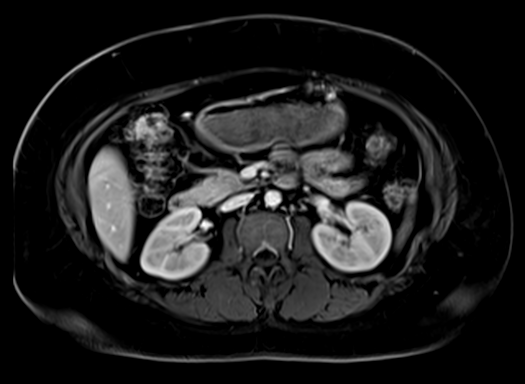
MRI abdomen, liver protocol, axial image.
Portal venous phase T1 with fat suppression.
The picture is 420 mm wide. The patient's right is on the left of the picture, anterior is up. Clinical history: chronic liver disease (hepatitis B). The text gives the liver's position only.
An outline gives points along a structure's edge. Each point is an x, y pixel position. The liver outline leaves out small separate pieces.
The outline of the liver runs through (111, 149) (115, 151) (122, 164) (129, 190) (130, 248) (129, 256) (127, 258) (114, 257) (100, 240) (92, 222) (92, 215) (89, 207) (90, 166) (103, 153).